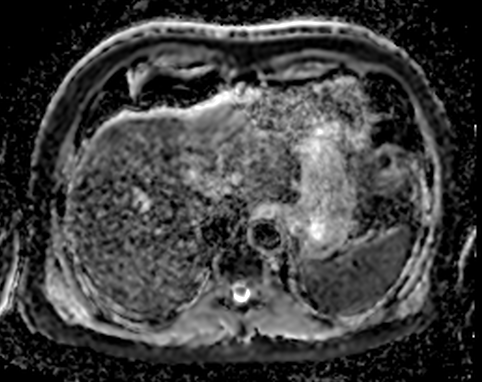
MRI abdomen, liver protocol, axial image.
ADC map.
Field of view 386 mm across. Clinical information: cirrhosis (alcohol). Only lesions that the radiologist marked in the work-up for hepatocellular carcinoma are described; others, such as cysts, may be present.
FINDINGS: Mass of 6.2 cm in segments II and III. It is visible on the ADC map. It is cut away from its widest part here.
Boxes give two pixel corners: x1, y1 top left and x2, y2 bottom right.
Position of the mass: x1=195 y1=106 x2=242 y2=139.
Conclusion: On the whole exam it was read as LI-RADS LR-5. HCC by imaging criteria.